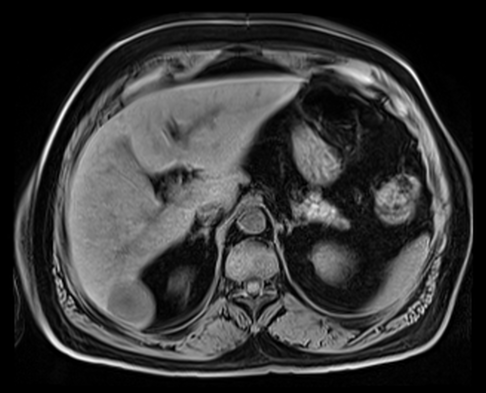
MRI of the liver, transverse image.
Pre-contrast T1 with fat suppression.
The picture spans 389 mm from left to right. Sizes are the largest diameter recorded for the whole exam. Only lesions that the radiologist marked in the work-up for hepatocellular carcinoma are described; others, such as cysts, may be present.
Findings: There is a 50 mm lesion in segments 6 and 7. It is darker than the liver on pre-contrast T1.
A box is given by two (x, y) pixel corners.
Bounding box of the lesion: (106, 282)-(151, 325).